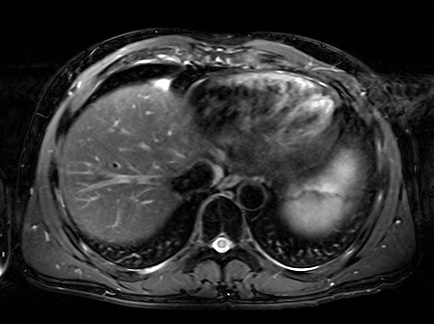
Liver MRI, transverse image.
T2 with fat suppression.
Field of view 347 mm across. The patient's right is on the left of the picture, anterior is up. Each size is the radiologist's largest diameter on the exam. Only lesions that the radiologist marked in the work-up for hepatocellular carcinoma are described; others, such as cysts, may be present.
IMPRESSION: No hepatocellular carcinoma was diagnosed in this patient. No cirrhosis was recorded.
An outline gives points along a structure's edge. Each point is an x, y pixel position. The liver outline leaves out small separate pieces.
Liver outline: (135, 86) (164, 87) (173, 97) (181, 100) (192, 119) (195, 129) (201, 136) (204, 146) (201, 148) (197, 159) (193, 164) (166, 184) (169, 189) (176, 193) (177, 201) (158, 224) (149, 233) (133, 242) (115, 242) (97, 237) (75, 217) (68, 202) (64, 187) (64, 154) (67, 141) (73, 127) (91, 105) (112, 92).